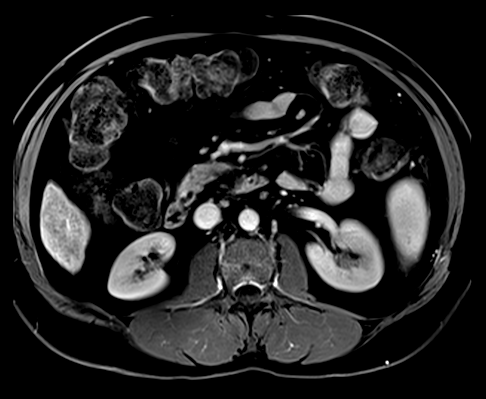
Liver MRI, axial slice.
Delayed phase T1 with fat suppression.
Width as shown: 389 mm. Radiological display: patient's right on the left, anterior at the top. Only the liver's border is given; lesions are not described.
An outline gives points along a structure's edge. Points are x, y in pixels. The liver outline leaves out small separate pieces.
The outline of the liver runs through (52, 185) (55, 187) (64, 202) (85, 220) (85, 234) (80, 245) (79, 257) (73, 269) (71, 269) (58, 256) (52, 247) (49, 238) (44, 233) (44, 193).